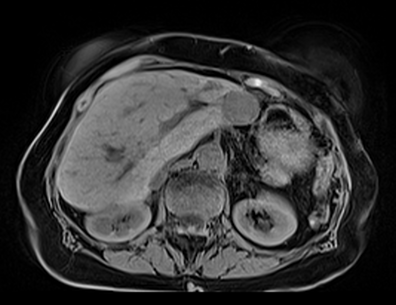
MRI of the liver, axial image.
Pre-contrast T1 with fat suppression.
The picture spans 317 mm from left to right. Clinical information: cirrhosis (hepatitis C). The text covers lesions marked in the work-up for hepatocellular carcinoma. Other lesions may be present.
Description: There is a lesion of 3.2 cm in the liver. It has low signal on pre-contrast T1.
Impression: Reading of the full exam: LI-RADS LR-5. Biopsy: moderately differentiated hepatocellular carcinoma.